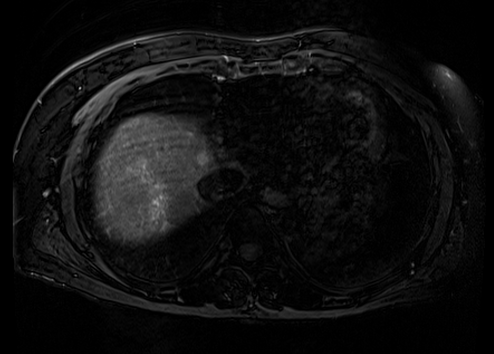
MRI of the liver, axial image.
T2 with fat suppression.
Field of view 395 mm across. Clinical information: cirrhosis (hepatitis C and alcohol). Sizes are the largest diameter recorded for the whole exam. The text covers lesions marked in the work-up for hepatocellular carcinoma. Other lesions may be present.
FINDINGS: There is a nodule of 12 mm in segment 4. It has high signal on T2.
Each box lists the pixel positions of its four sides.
The nodule lies within left=197, top=154, right=207, bottom=163.
Summary: Reading of the full exam: LI-RADS category LR-4 (probably HCC). The radiologist's working diagnosis was a dysplastic nodule.